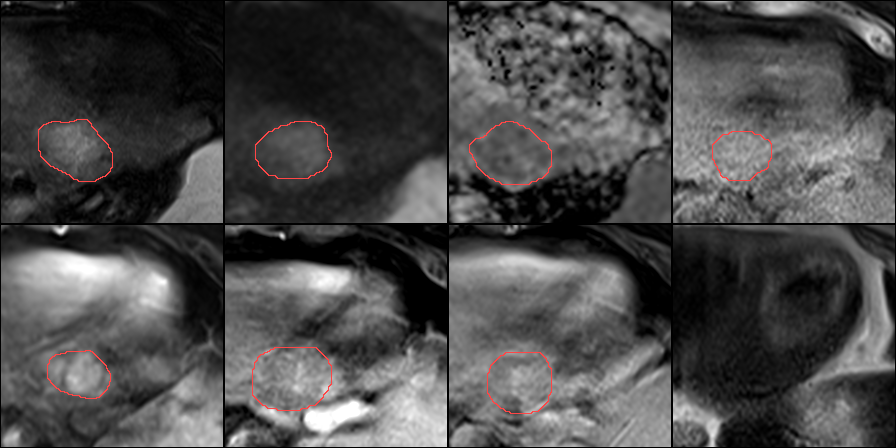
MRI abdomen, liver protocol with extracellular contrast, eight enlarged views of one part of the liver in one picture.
Tiles from left to right. Upper row: fat-suppressed T2; high-b DWI; ADC map; pre-contrast T1. Lower row: arterial phase; portal venous phase; delayed phase; T2 HASTE.
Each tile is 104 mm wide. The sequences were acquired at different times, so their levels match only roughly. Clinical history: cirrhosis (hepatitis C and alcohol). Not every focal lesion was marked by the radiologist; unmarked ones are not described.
Findings: This image shows a 37 mm segment 2 lesion. It is brighter than the liver on T2. It has high signal on high b-value diffusion. It is visible on the ADC map. It is about isointense to the liver on pre-contrast T1. It is hyperenhancing in the arterial phase. It has nearly the same signal as the liver in the portal venous phase and shows no capsule. It is about isointense to the liver in the delayed phase. Washout was recorded for this lesion and is subtle at most on these views.
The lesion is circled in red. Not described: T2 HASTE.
Impression: Lesion of 37 mm in segment 2. LI-RADS LR-5. HCC by imaging criteria.